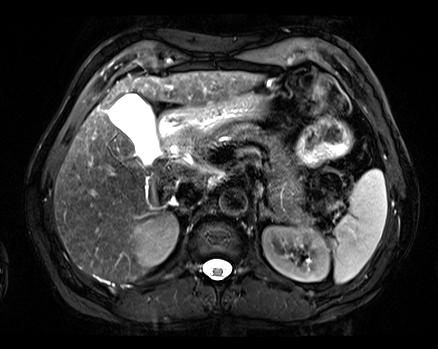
MRI of the liver, transverse image.
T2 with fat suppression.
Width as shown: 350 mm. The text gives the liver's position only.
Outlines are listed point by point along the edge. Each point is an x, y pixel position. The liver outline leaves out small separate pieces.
The liver's border passes through 193,72 252,73 264,77 245,88 236,89 226,95 204,100 177,100 152,97 139,90 127,90 114,98 104,107 103,113 109,124 114,129 128,137 132,144 131,157 138,158 143,166 142,199 147,207 137,212 137,218 131,227 130,234 132,251 140,265 141,273 138,276 127,279 117,279 104,272 91,268 81,261 68,244 60,222 59,211 57,209 60,176 75,141 81,134 83,126 90,116 102,105 112,92 124,83 141,77 156,77 162,80 167,80 182,73.